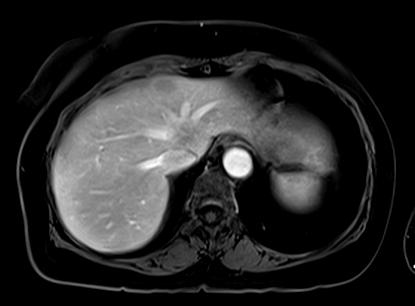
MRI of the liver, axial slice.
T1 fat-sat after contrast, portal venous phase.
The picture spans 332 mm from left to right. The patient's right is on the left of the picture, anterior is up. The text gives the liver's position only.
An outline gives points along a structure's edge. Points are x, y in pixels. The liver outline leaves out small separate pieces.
Liver outline: 174,72 215,72 217,74 227,74 253,86 259,91 270,94 274,97 279,97 297,108 303,109 310,114 328,134 336,150 336,159 331,168 324,171 317,171 308,165 297,162 280,162 276,165 268,165 260,160 254,154 252,148 237,136 224,135 225,133 221,132 210,140 200,162 188,168 172,171 169,174 169,197 163,217 159,227 147,239 145,239 141,245 125,252 91,251 81,243 75,229 67,220 65,213 62,212 62,209 55,199 55,187 53,185 53,145 58,136 59,130 77,111 99,93 135,78 147,75 171,74.